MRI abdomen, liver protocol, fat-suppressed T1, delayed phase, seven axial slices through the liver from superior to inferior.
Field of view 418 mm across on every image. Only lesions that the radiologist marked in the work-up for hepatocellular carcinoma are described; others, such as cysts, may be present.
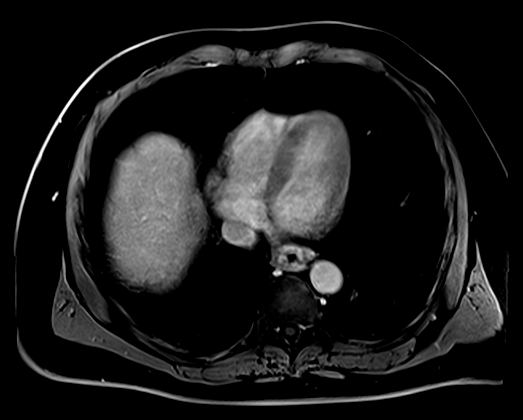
(1/7)
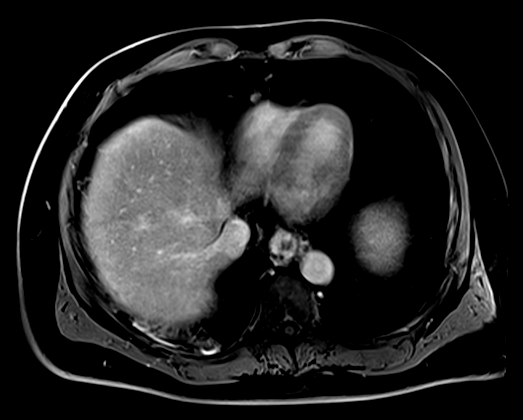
(2/7)
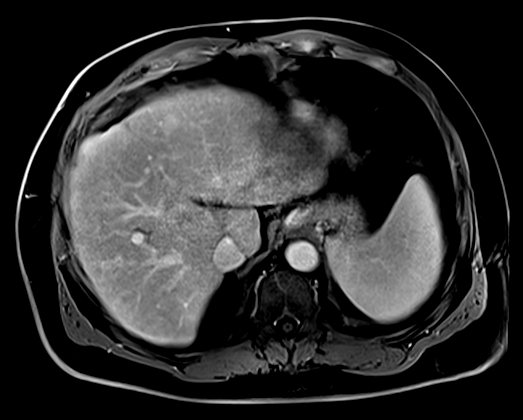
(3/7) A nodule in segment II remains hyperintense to the liver in the delayed phase without washout and has no enhancing capsule.
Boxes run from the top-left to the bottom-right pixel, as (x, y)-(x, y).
Position of the nodule in segment II: (162, 114)-(176, 135).
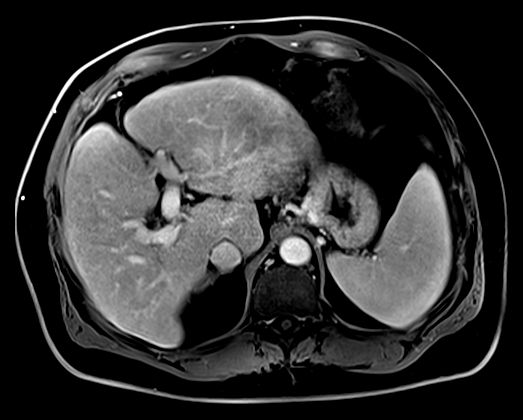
(4/7)
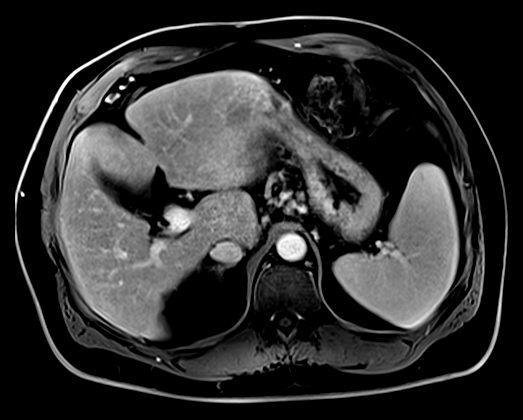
(5/7) A 32 mm segment IV mass has nearly the same signal as the liver in the delayed phase. Bounding box of the mass in segment IV: (103, 148)-(128, 174).
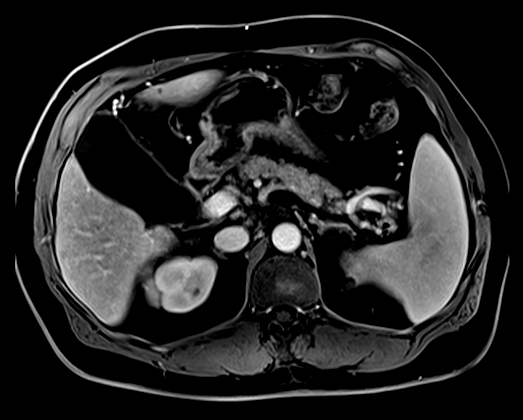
(6/7)
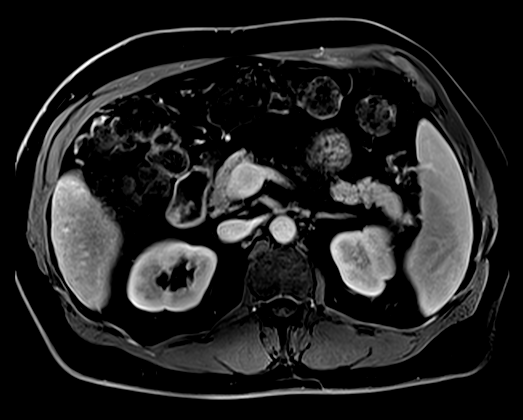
(7/7) An 18 mm nodule in segment V shows no washout in the delayed phase and has no enhancing capsule. The nodule in segment V lies within (71, 189)-(88, 206).
{"findings": "The 26 mm segment VIII nodule has no correlate in the delayed phase. The nodule of 21 mm in segment VI is not visible in the delayed phase.", "impression": "Marked on the whole exam (five): 26 mm nodule in segment VIII, LR-3, presumed dysplastic nodule; mass of 32 mm in segment IV, LR-5, HCC by imaging; nodule of 18 mm in segment V, LR-4, presumed dysplastic nodule; nodule in segment II, LR-4, presumed dysplastic nodule; nodule of 21 mm in segment VI, LR-3, presumed dysplastic nodule. Recorded pattern: single tumor; Barcelona criteria: early stage. Background: cirrhosis. The radiologist recorded moderate cirrhotic distortion and varices as a sign of portal hypertension."}